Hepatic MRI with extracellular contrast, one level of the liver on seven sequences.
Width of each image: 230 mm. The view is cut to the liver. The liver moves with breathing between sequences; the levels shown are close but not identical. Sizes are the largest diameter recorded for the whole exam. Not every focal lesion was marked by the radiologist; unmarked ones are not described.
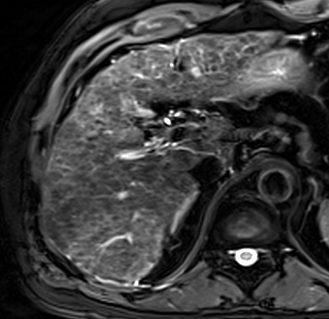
Image 1: T2 with fat suppression. A nodule of 10 mm in segment III is hyperintense on T2.
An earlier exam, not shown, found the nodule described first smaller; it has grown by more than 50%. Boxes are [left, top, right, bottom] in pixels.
Bounding box of the nodule: [191, 66, 201, 77].
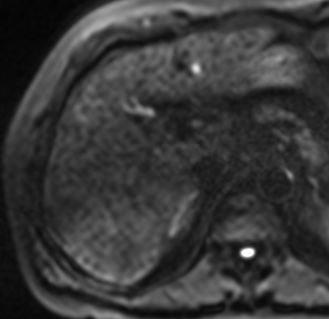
Image 2: DWI at high b-value (b = 800 s/mm²). The nodule is markedly hyperintense on high b-value diffusion. Bounding box of the nodule: [191, 63, 199, 72].
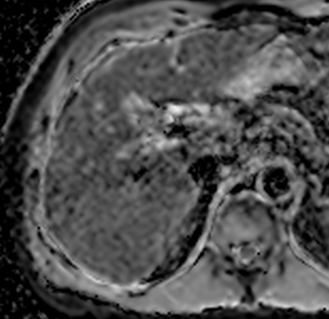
Image 3: Apparent diffusion coefficient map. The nodule can be seen on the ADC map. Position of the nodule: [189, 67, 199, 74].
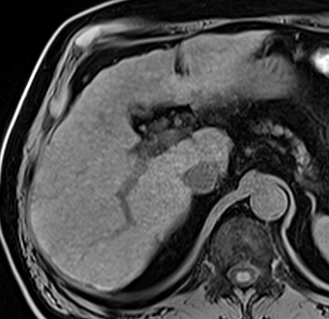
Image 4: Pre-contrast T1 with fat suppression. The nodule is darker than the liver on pre-contrast T1. Position of the nodule: [192, 67, 200, 76].
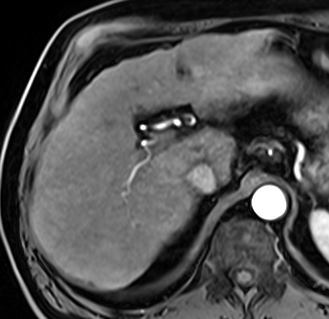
Image 5: Fat-suppressed T1, arterial phase. The nodule shows arterial phase hyperenhancement. Position of the nodule: [193, 66, 203, 78].
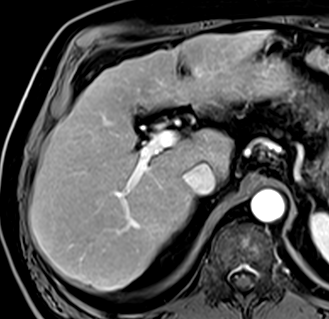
Image 6: Fat-suppressed T1, portal venous phase. The nodule is brighter than the liver in the portal venous phase. The nodule lies within [194, 66, 202, 75].
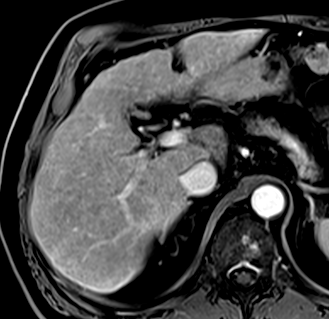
Image 7: Fat-suppressed T1, delayed phase. The nodule is about isointense to the liver in the delayed phase and is bordered by an enhancing capsule. The nodule lies within [191, 63, 200, 73].
Washout was recorded for this lesion and is subtle at most on these images. LR-5, definitely HCC. Diagnosed as hepatocellular carcinoma on imaging.